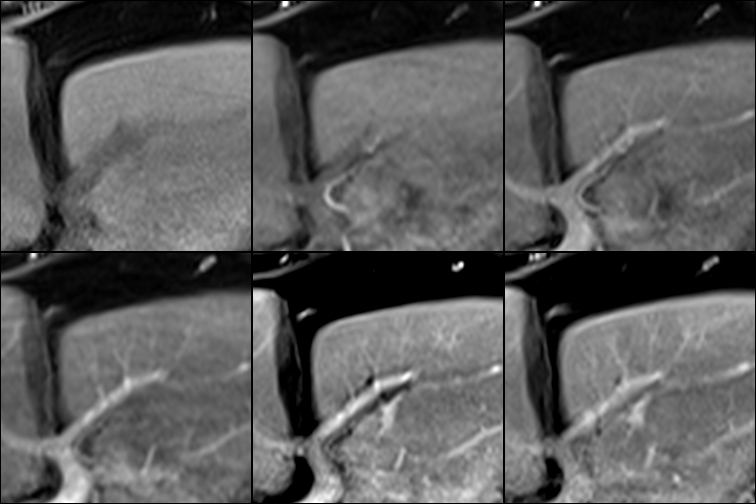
MRI abdomen, liver protocol with gadolinium, a panel of six enlarged axial views of the same region.
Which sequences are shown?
Top row, left to right: pre-contrast T1; first of three arterial acquisitions; arterial phase, second of three in one breath-hold. Bottom row: third of three arterial acquisitions; portal venous phase; delayed phase.
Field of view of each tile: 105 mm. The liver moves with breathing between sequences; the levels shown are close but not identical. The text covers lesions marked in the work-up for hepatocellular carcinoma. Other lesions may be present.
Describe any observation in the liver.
This patient had no HCC. No cirrhosis was recorded.